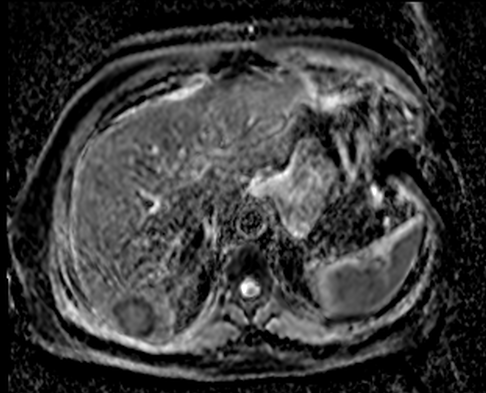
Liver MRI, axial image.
Apparent diffusion coefficient map.
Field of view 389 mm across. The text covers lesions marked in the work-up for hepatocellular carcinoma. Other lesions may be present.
FINDINGS: A mass of 50 mm in segments 6 and 7 is seen. It is visible on the ADC map. It is cut away from its widest part here.
Summary: On the whole exam it was read as LI-RADS category LR-5 (definitely HCC). HCC by imaging criteria.